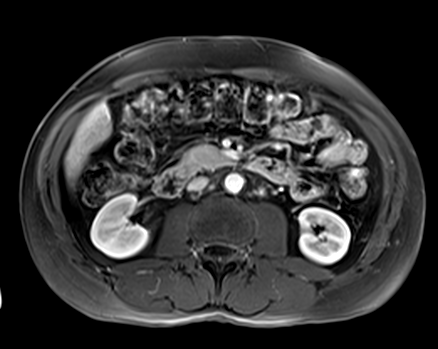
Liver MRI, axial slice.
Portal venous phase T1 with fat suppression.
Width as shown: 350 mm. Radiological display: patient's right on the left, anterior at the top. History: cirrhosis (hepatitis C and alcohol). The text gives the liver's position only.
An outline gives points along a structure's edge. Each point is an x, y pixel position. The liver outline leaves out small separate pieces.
The outline of the liver runs through (104, 103) (110, 118) (110, 129) (98, 145) (92, 147) (86, 153) (83, 168) (79, 172) (76, 182) (72, 182) (65, 173) (65, 158) (72, 150) (77, 136) (89, 121) (94, 111).